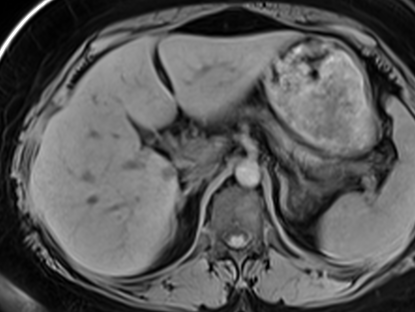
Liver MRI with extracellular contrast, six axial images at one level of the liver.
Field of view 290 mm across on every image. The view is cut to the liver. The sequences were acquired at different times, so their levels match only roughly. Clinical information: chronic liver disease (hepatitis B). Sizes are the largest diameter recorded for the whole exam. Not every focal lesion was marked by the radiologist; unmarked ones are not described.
1. Fat-suppressed T1 before contrast. A 14 mm lesion in segment 5 has low signal on pre-contrast T1.
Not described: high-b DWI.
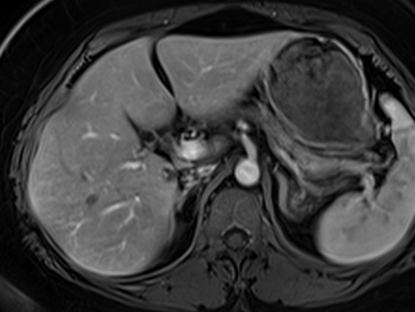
2. Arterial phase T1 with fat suppression. The lesion is darker than the liver in the arterial phase.
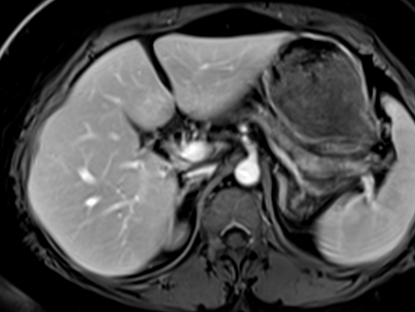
3. Portal venous phase T1 with fat suppression. The lesion is darker than the liver in the portal venous phase.
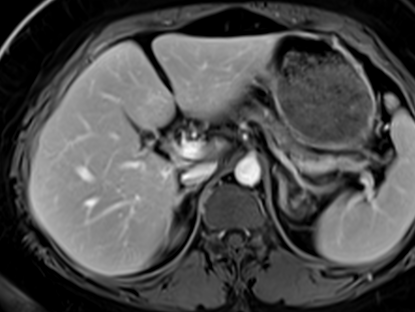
4. Delayed phase T1 with fat suppression. The lesion stays brighter than the liver in the delayed phase (no washout) and shows no capsule.
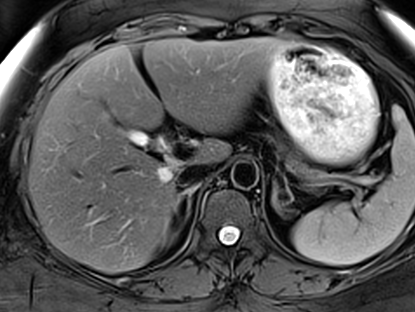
5. T2 with fat suppression. The lesion has high signal on T2.
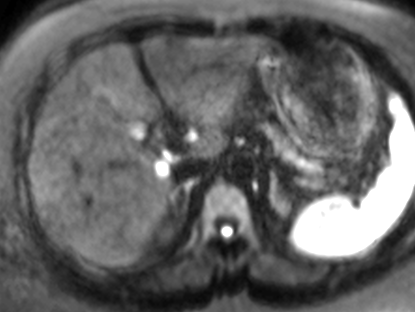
6. Diffusion-weighted, high b-value (b = 800).
Impression: 14 mm segment 5 lesion. LI-RADS LR-2. Recorded as a hemangioma.